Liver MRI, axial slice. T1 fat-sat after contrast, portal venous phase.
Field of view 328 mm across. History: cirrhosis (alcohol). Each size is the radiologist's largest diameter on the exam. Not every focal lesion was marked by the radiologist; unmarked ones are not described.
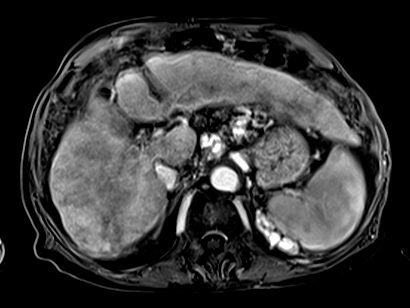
FINDINGS: This image shows a 13 mm lesion in segment VII. It stays brighter than the liver in the portal venous phase (no washout) and shows no capsule.
Summary: Reading of the full exam: LR-5, definitely HCC. Biopsy showed moderately differentiated hepatocellular carcinoma.